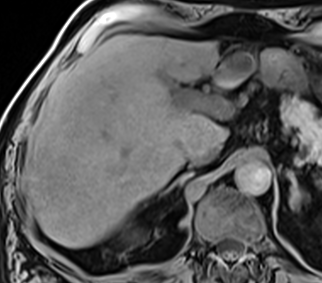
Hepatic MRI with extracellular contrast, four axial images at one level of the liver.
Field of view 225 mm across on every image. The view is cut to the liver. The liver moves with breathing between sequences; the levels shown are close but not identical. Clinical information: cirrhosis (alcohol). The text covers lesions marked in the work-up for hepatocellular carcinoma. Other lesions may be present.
1. Unenhanced T1 fat-sat.
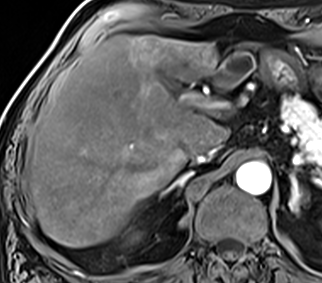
2. Arterial phase T1 with fat suppression.
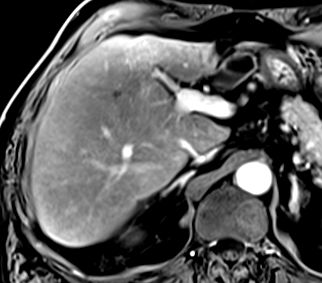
3. Fat-suppressed T1, portal venous phase.
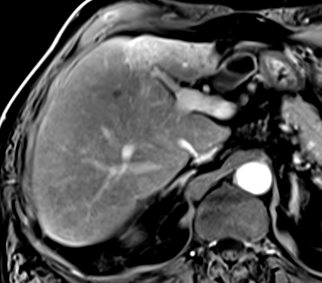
4. Delayed phase T1 with fat suppression.
IMPRESSION: This patient had no HCC.